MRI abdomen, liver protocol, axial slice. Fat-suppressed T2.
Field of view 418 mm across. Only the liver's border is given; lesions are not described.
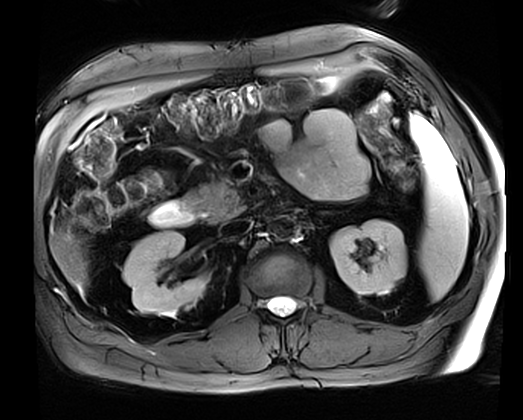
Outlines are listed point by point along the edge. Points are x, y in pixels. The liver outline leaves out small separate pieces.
The outline of the liver runs through 52,238 66,238 72,241 77,249 80,269 83,275 83,284 79,283 61,262 51,245.